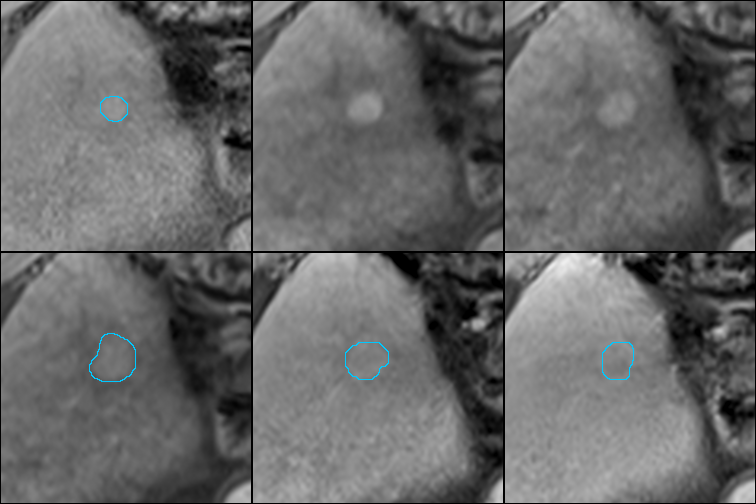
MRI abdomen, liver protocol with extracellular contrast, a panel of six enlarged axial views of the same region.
Top row, left to right: pre-contrast T1; arterial phase, first of three in one breath-hold; arterial phase, second of three in one breath-hold. Bottom row: arterial phase, third of three in one breath-hold; portal venous phase; delayed phase.
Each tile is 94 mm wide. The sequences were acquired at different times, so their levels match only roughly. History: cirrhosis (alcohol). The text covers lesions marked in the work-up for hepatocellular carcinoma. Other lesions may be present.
Description: An 18 mm observation in segment 5 is seen. It is slightly brighter than the liver on pre-contrast T1. It is hyperintense in the arterial phase. It is about isointense to the liver in the portal venous phase. It washes out in the delayed phase. An enhancing capsule was recorded for this lesion.
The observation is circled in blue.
Conclusion: 18 mm segment 5 observation. Major features: arterial phase hyperenhancement, washout and an enhancing capsule. LR-5 (definitely HCC). Diagnosed as hepatocellular carcinoma on imaging.